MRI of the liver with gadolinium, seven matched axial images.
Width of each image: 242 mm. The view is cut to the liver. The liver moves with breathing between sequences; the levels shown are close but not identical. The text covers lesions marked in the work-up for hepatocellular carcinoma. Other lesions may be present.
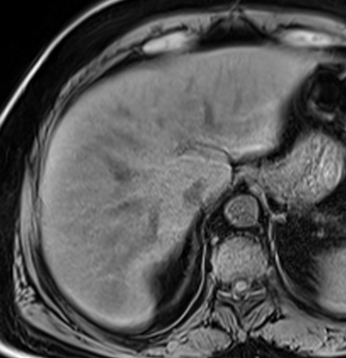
1. Unenhanced T1 fat-sat. The nodule of 14 mm in segment 1 is not visible on pre-contrast T1.
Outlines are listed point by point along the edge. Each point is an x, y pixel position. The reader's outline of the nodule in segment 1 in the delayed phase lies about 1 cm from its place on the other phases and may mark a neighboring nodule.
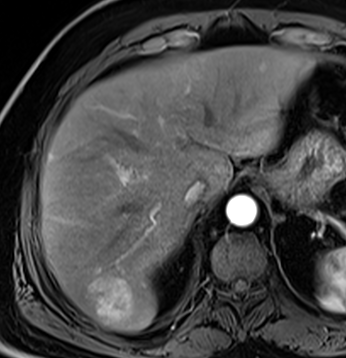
2. T1 fat-sat after contrast, arterial phase. The nodule in segment 1 enhances more than the liver in the arterial phase. Outline of the nodule in segment 1: 216,164 220,164 227,169 227,174 222,175 213,169.
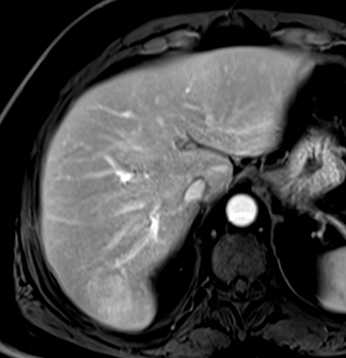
3. T1 fat-sat after contrast, portal venous phase. The nodule in segment 1 remains hyperintense to the liver in the portal venous phase without washout and has no enhancing capsule. Outline of the nodule in segment 1: 213,167 223,167 224,171 222,173 217,173.
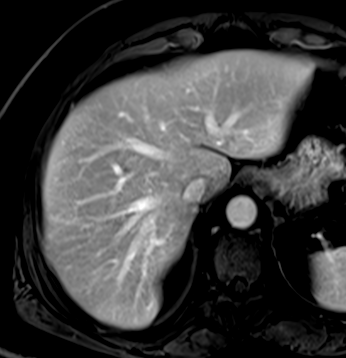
4. Delayed phase T1 with fat suppression. The nodule in segment 1 is about isointense to the liver in the delayed phase. Outline of the nodule in segment 1: 214,171 220,171 223,175 216,176 213,173.
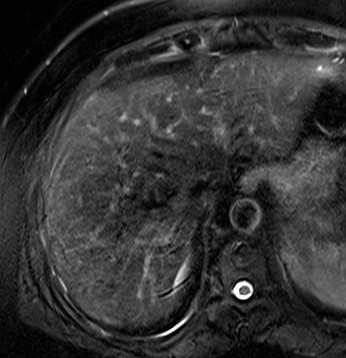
5. T2 fat-sat. The nodule in segment 1 has no correlate on T2.
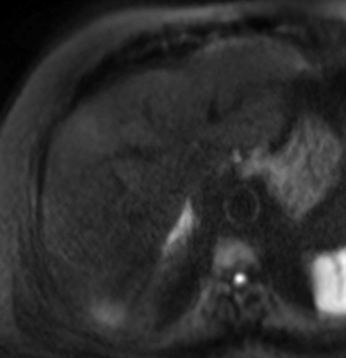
6. DWI at high b-value (b = 600 s/mm²). The nodule in segment 1 has high signal on high b-value diffusion. The outline of the nodule in segment 1 runs through 221,162 227,164 224,173 219,173 217,171.
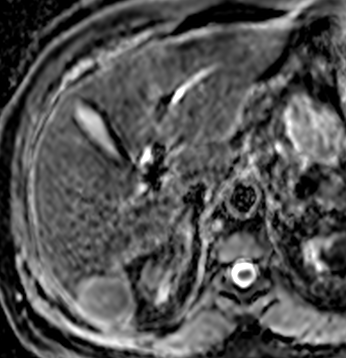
7. Apparent diffusion coefficient map. The nodule in segment 1 has a lower ADC than the liver. Outline of the nodule in segment 1: 213,142 221,144 227,150 225,152 211,152 210,145.
These views pass off its widest part. Major LI-RADS features recorded: arterial phase hyperenhancement and washout. LI-RADS category LR-5 (definitely HCC). HCC by imaging criteria. Also in view: a 50 mm mass in segments 6 and 7 (LR-5, HCC by imaging).